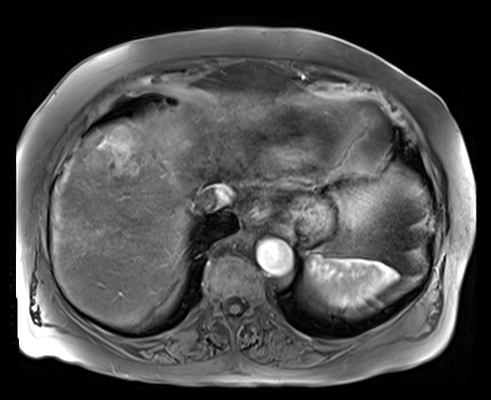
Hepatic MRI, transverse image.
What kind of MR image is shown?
Arterial phase T1 with fat suppression.
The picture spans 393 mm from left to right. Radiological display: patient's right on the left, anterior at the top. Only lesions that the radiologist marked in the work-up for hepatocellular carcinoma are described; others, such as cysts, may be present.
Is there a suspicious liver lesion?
An observation of 57 mm in segment VIII is seen. It enhances more than the liver in the arterial phase.
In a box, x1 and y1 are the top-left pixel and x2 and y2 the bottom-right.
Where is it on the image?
Bounding box of the observation: x1=87 y1=126 x2=138 y2=178.